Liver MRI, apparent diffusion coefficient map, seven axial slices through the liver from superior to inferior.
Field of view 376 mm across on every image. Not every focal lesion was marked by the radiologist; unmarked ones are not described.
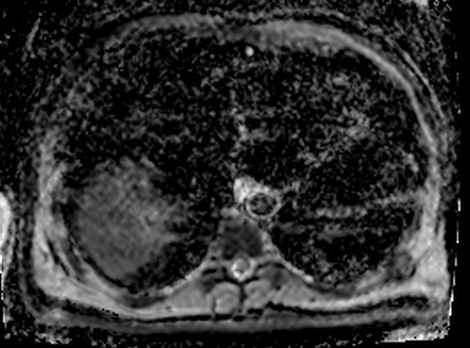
1.
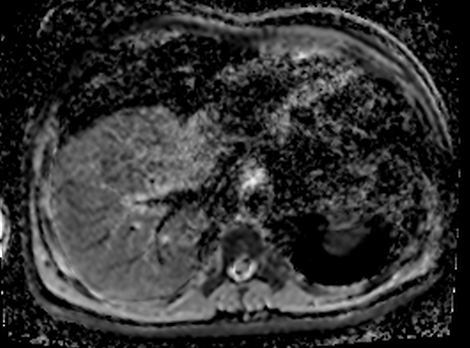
2.
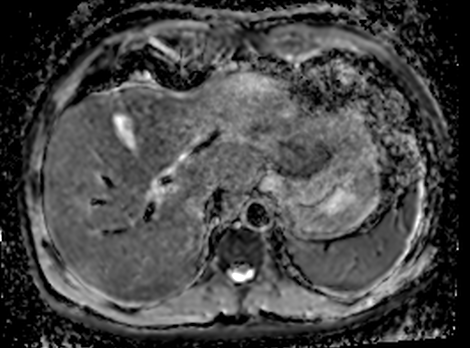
3.
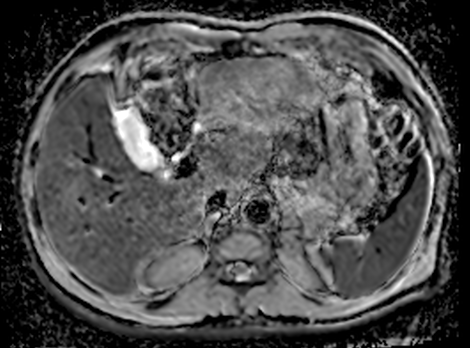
4.
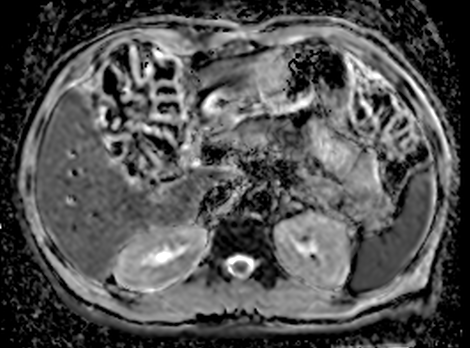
5.
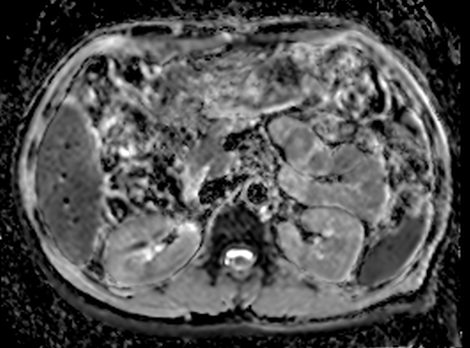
6.
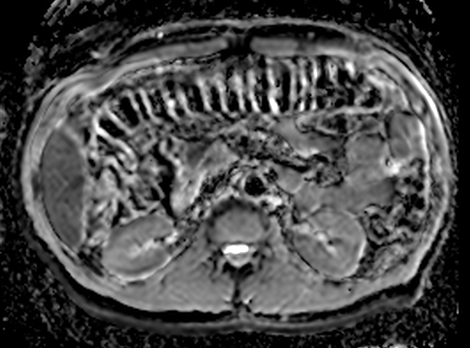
7.
- Impression: This patient had no HCC. Background: cirrhosis.